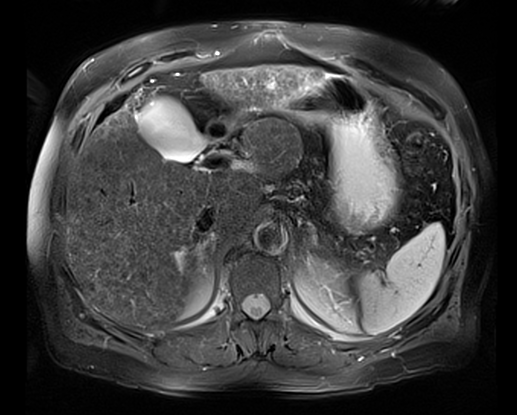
MRI abdomen, liver protocol, axial slice.
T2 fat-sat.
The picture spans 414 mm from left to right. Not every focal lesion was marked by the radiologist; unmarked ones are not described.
- Findings: Nodule of 1.2 cm in segment III. It is hyperintense on T2.
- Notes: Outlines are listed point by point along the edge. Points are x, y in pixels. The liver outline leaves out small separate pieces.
- Position: Outline of the nodule: (267, 81) (276, 81) (276, 87) (274, 89) (268, 89) (266, 86).
- Impression: With all sequences, the radiologist's category is LR-5 (definitely HCC). Diagnosed as hepatocellular carcinoma on imaging.
Liver outline: (140, 87) (143, 87) (128, 113) (134, 124) (137, 140) (154, 151) (162, 168) (176, 166) (187, 175) (236, 172) (245, 177) (257, 168) (257, 157) (251, 153) (245, 139) (246, 128) (255, 122) (282, 119) (294, 128) (300, 139) (297, 157) (286, 171) (279, 174) (254, 171) (250, 182) (256, 191) (256, 201) (247, 218) (234, 232) (220, 230) (217, 217) (222, 209) (219, 205) (206, 205) (192, 216) (186, 233) (171, 247) (174, 267) (181, 283) (181, 296) (178, 304) (166, 317) (153, 322) (121, 317) (95, 302) (80, 284) (69, 252) (69, 214) (83, 150) (97, 127) (111, 114) (120, 110). A separate part of the liver in this plane: (265, 67) (289, 67) (301, 70) (318, 70) (320, 72) (327, 73) (310, 86) (294, 90) (270, 100) (263, 106) (248, 106) (246, 104) (238, 103) (207, 78) (208, 73) (213, 72) (232, 72) (234, 70) (262, 69).